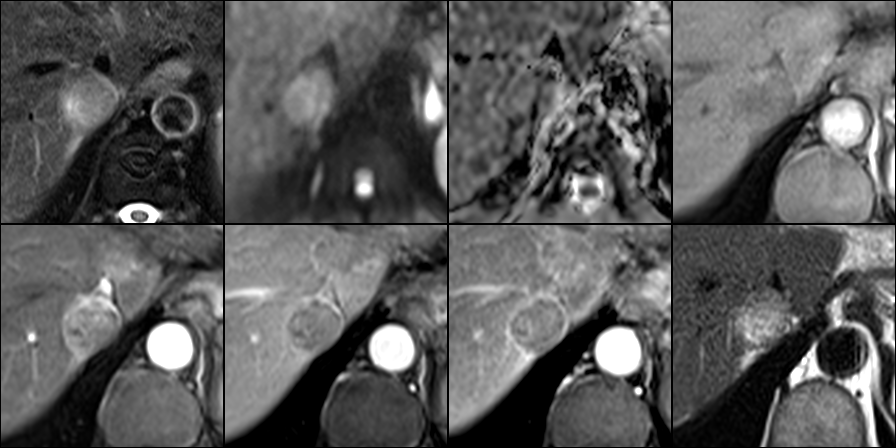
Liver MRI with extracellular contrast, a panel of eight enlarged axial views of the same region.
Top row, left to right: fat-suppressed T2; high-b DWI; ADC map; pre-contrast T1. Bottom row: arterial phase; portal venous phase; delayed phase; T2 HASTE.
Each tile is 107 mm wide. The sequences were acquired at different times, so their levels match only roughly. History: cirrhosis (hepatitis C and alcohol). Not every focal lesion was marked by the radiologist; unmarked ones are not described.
- Findings: A 32 mm segment 7 observation is seen. It is brighter than the liver on T2. It is brighter than the liver on high b-value diffusion. It is visible on the ADC map. It is hypointense on pre-contrast T1. It is hyperenhancing in the arterial phase. It is darker than the liver in the portal venous phase (washout). It is darker than the liver in the delayed phase (washout) and is bordered by an enhancing capsule.
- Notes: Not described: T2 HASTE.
- Impression: 32 mm observation in segment 7. Major LI-RADS features recorded: arterial phase hyperenhancement, washout and an enhancing capsule. LI-RADS category LR-5 (definitely HCC). Biopsy showed moderately differentiated hepatocellular carcinoma.